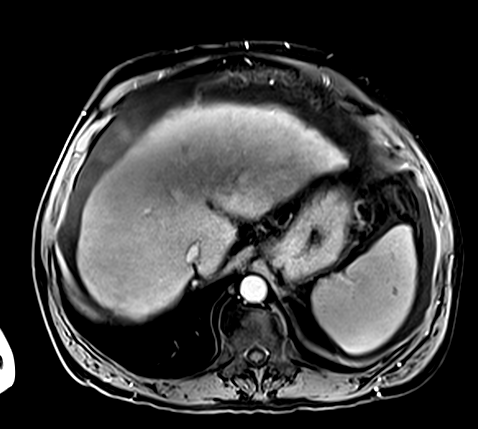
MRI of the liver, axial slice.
T1 fat-sat after contrast, portal venous phase.
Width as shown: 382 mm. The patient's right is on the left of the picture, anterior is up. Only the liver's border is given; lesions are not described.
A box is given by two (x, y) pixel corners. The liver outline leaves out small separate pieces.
The liver lies within (81, 109)-(343, 313).